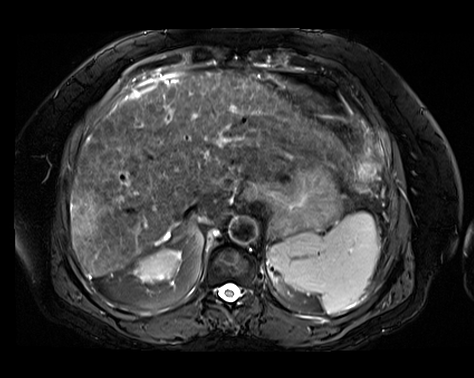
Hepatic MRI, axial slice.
T2 fat-sat.
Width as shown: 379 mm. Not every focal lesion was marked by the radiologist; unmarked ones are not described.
Findings: Lesion of 63 mm in segments 5, 6, 7 and 8. It is hyperintense on T2. This slice passes off its center.
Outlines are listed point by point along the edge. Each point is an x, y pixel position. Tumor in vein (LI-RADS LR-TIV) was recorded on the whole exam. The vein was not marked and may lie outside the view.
The outline of the lesion runs through (84, 192) (94, 193) (97, 195) (101, 198) (103, 204) (107, 208) (100, 221) (100, 232) (97, 238) (82, 238) (72, 232) (71, 208) (74, 202).